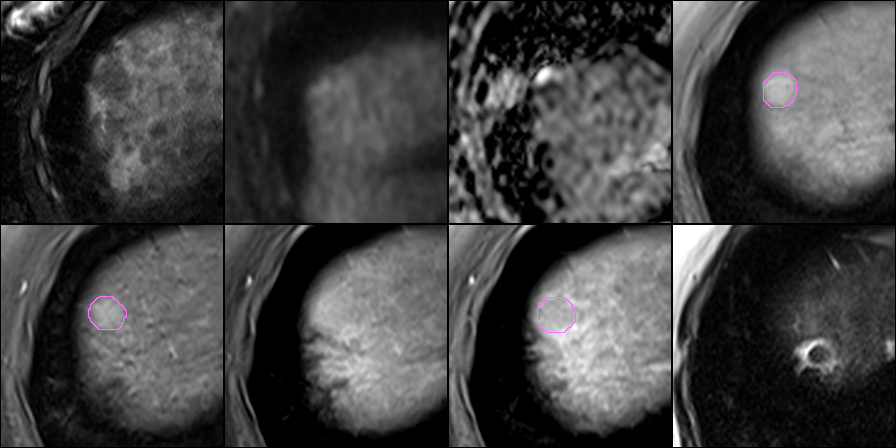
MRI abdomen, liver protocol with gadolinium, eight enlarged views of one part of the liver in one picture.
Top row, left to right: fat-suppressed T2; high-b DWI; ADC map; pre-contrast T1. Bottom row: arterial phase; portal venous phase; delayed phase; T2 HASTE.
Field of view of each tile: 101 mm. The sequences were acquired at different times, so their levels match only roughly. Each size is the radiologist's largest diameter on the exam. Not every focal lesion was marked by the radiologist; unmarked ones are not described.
This image shows an observation of 16 mm in segment VIII. It has high signal on pre-contrast T1. It shows arterial phase hyperenhancement. It is about isointense to the liver in the delayed phase and shows no capsule. It cannot be told from the liver on high b-value diffusion or in the portal venous phase. Washout in the delayed phase was recorded for this lesion and is subtle at most on these views.
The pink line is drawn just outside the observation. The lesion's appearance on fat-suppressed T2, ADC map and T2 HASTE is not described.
Major features: arterial phase hyperenhancement and washout. LR-5 (definitely HCC). HCC by imaging criteria.